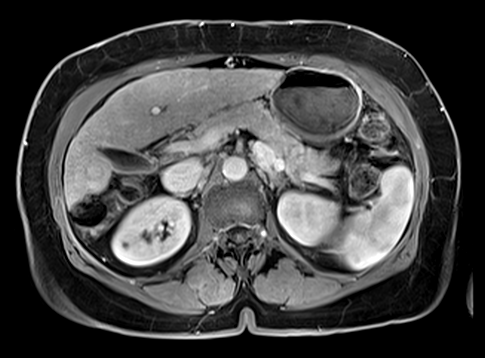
Liver MRI, axial slice.
Fat-suppressed T1, portal venous phase.
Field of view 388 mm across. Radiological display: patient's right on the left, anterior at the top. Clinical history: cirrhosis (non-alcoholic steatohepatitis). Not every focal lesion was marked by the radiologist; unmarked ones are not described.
Reading: There is a lesion of 3.0 cm in segment 5. It shows no washout in the portal venous phase.
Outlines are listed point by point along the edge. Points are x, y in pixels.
The outline of the lesion runs through 95,160 105,161 110,167 110,178 107,182 106,188 101,191 90,191 86,187 86,166 91,161.
Conclusion: Reading of the full exam: LI-RADS LR-5. Biopsy: well differentiated hepatocellular carcinoma.